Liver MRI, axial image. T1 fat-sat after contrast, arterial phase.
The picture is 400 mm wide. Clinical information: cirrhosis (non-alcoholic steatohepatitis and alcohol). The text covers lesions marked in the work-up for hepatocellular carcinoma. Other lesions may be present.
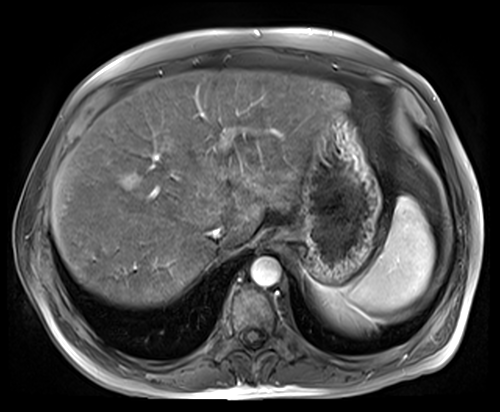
Description: 17 mm segment 8 nodule. It enhances more than the liver in the arterial phase.